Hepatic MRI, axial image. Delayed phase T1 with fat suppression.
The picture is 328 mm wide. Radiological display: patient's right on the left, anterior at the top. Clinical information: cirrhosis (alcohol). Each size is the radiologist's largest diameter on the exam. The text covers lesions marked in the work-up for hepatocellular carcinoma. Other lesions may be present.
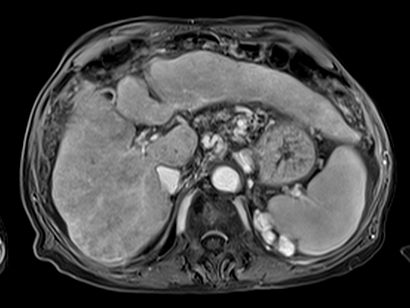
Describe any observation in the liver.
This image shows a 1.3 cm segment 7 observation. It is partly darker than the liver in the delayed phase (subtle washout) and shows no capsule. This slice passes off its center.
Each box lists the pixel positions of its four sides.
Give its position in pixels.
Position of the observation: left=90, top=218, right=99, bottom=223.
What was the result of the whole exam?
Reading of the full exam: LI-RADS category LR-5 (definitely HCC). Biopsy: moderately differentiated hepatocellular carcinoma.